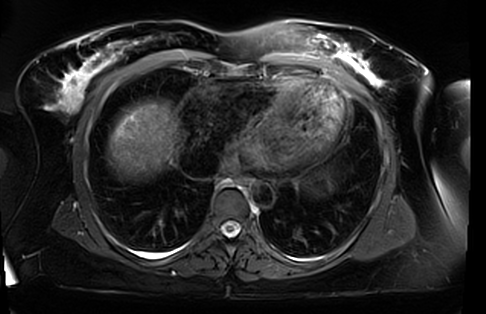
MRI abdomen, liver protocol, axial image.
T2 fat-sat.
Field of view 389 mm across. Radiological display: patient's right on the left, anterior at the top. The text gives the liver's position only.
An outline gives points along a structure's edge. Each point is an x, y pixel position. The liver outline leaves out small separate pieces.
The outline of the liver runs through (147, 106) (159, 106) (168, 111) (172, 122) (171, 154) (164, 162) (146, 171) (137, 174) (127, 174) (114, 157) (109, 147) (109, 139) (113, 132) (128, 117).